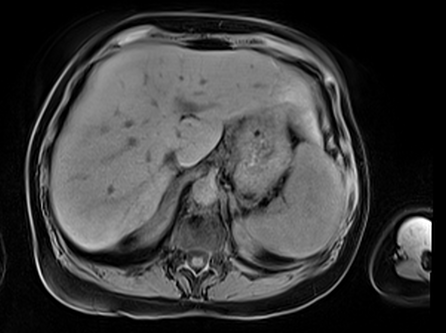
Hepatic MRI, transverse image.
Unenhanced T1 fat-sat.
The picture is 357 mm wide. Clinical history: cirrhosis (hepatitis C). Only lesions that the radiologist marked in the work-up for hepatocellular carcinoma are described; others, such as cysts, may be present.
Observation of 12 mm in segment VIII. It is darker than the liver on pre-contrast T1. It is cut away from its widest part here. With all sequences, the radiologist's category is LR-4 (probably HCC). Tissue diagnosis: moderately differentiated HCC.